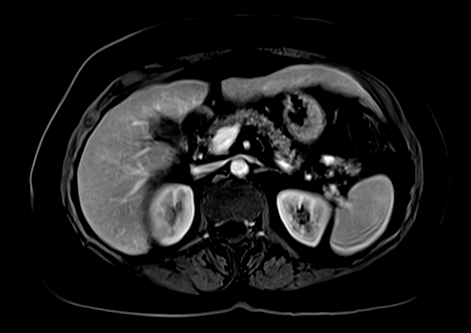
Hepatic MRI, transverse image.
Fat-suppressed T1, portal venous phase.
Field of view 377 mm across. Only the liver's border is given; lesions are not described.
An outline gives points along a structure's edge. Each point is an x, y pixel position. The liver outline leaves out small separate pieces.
Liver outline: (188, 81) (196, 81) (206, 86) (205, 95) (196, 105) (187, 108) (180, 117) (169, 116) (161, 108) (154, 107) (153, 108) (157, 112) (157, 116) (148, 117) (144, 123) (144, 133) (152, 141) (168, 145) (174, 154) (171, 161) (164, 168) (155, 171) (150, 176) (147, 190) (142, 200) (141, 218) (147, 246) (140, 252) (126, 251) (109, 243) (97, 233) (81, 203) (78, 179) (83, 166) (84, 154) (99, 124) (117, 106) (126, 102) (132, 96) (151, 87) (162, 87) (166, 84) (186, 83). Another part of it: (294, 66) (321, 66) (335, 69) (352, 77) (380, 108) (381, 114) (362, 95) (333, 88) (317, 80) (302, 85) (285, 86) (267, 94) (257, 92) (250, 96) (231, 95) (224, 88) (224, 83) (228, 80) (262, 80) (273, 77).